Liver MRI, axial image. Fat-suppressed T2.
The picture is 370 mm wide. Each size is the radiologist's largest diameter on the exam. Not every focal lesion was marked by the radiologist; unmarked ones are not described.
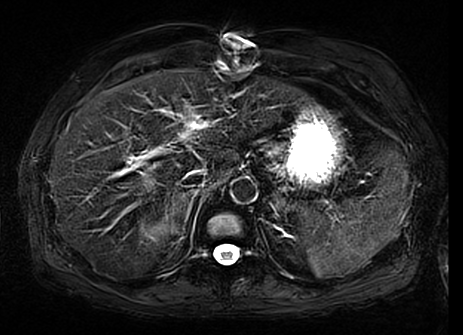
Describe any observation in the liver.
Lesion in segments II and IV. It is slightly brighter than the liver on T2.
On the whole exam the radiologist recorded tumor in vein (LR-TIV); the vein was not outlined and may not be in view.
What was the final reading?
Biopsy: well differentiated hepatocellular carcinoma.